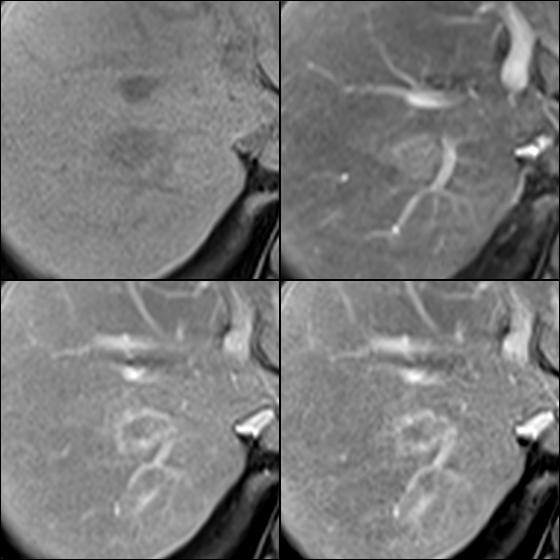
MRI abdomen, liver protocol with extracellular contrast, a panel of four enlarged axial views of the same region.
Tiles from left to right. Upper row: pre-contrast T1; arterial phase. Lower row: portal venous phase; delayed phase.
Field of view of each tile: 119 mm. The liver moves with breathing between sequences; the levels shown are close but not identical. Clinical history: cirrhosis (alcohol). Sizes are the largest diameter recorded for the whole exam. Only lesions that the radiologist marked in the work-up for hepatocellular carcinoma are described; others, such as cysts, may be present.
A lesion of 30 mm in segment 7 is seen. It has low signal on pre-contrast T1. It is hyperenhancing in the arterial phase. It is about isointense to the liver in the portal venous phase. It has nearly the same signal as the liver in the delayed phase and has an enhancing capsule. Washout was recorded for this lesion and is subtle at most on these views. It is cut away from its widest part on these views.
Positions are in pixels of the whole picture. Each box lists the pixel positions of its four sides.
On the portal venous phase tile, the lesion lies within left=118, top=414, right=156, bottom=457. Major features: arterial phase hyperenhancement, washout and an enhancing capsule. LR-5, definitely HCC. Biopsy showed poorly differentiated hepatocellular carcinoma.